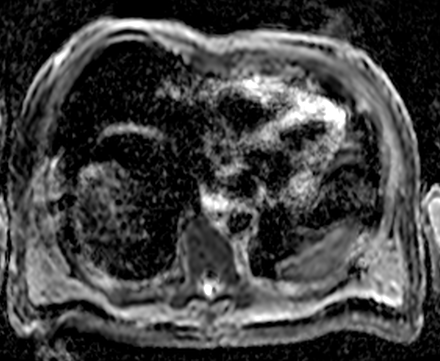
Hepatic MRI, apparent diffusion coefficient map, series of seven axial images through the liver, cranial to caudal.
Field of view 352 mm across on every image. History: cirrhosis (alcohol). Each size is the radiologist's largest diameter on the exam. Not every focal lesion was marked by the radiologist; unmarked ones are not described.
(1/7)
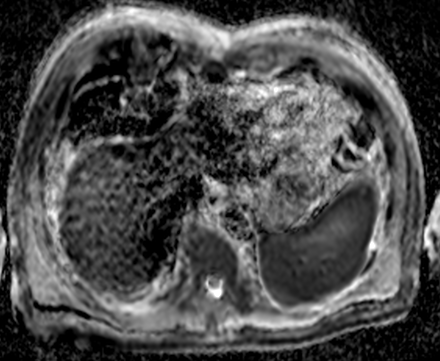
(2/7)
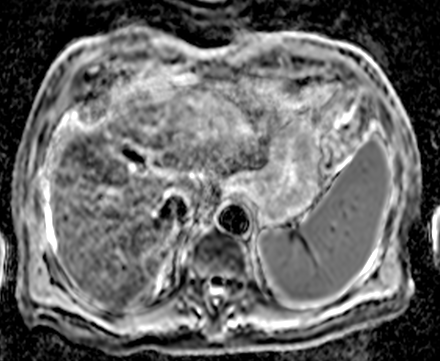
(3/7)
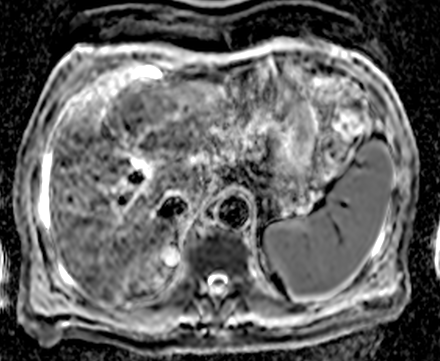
(4/7)
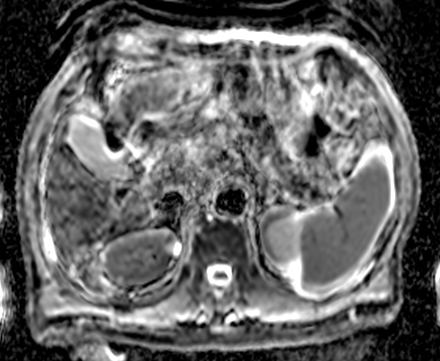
(5/7) A 3.0 cm lesion in segment 5 can be seen on the ADC map.
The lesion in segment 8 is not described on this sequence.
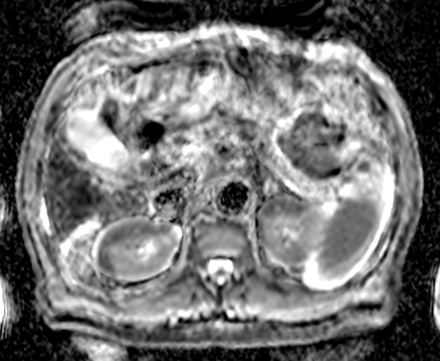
(6/7) The lesion in segment 5 is seen again.
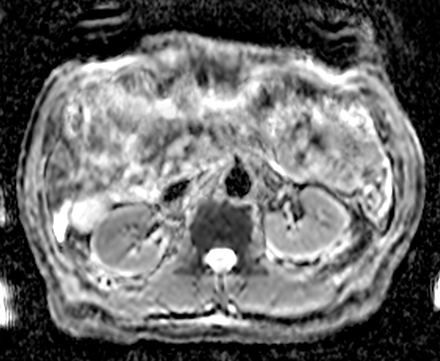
(7/7)
{"impression": "Two lesions marked on this exam: 9 mm lesion in segment 8, LR-4, presumed dysplastic nodule; lesion of 3.0 cm in segment 5, LR-5, HCC by imaging. Recorded pattern: multiple tumors; Barcelona criteria: early stage. The radiologist recorded extensive cirrhotic distortion and varices as a sign of portal hypertension."}